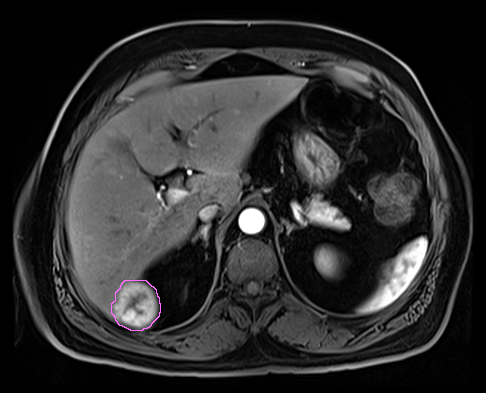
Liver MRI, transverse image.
T1 fat-sat after contrast, arterial phase.
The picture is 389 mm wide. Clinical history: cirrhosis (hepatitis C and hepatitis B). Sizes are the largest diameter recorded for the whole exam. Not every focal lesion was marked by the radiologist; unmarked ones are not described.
- Findings: 5.0 cm lesion in segments 6 and 7. It is hyperenhancing in the arterial phase.
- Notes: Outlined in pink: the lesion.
- Impression: Reading of the full exam: LR-5, definitely HCC. Diagnosed as hepatocellular carcinoma on imaging.